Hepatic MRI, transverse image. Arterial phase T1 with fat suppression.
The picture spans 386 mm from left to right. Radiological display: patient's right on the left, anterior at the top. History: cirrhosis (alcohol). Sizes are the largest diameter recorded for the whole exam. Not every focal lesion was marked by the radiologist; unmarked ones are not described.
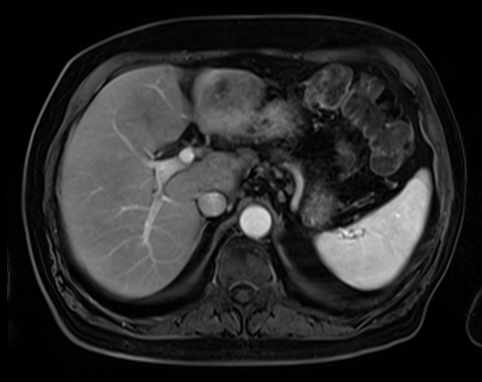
Description: This image shows a 62 mm observation in segments II and III. It is darker than the liver in the arterial phase. It is cut away from its widest part here. Arterial phase hyperenhancement was recorded for this lesion but is not obvious on this image.
Conclusion: With all sequences, the radiologist's category is LI-RADS category LR-5 (definitely HCC). HCC by imaging criteria.